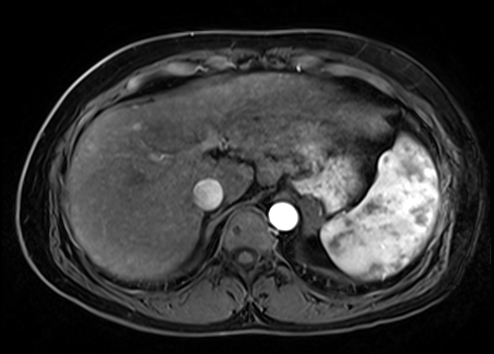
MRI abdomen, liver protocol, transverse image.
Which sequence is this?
Arterial phase T1 with fat suppression.
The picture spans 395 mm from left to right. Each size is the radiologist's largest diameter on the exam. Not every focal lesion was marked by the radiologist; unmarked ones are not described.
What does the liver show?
There is a 9 mm segment VIII nodule. It is hyperenhancing in the arterial phase.
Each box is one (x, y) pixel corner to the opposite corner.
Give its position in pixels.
The nodule lies within (133, 123) to (141, 130).